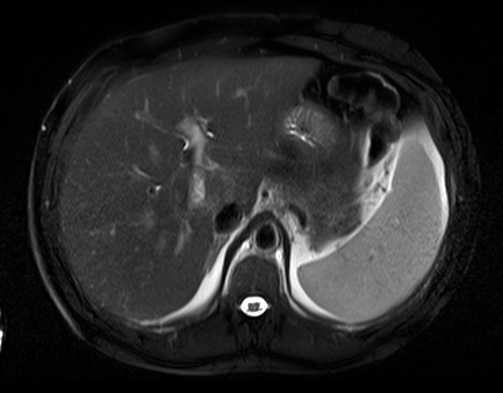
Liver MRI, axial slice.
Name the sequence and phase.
T2 with fat suppression.
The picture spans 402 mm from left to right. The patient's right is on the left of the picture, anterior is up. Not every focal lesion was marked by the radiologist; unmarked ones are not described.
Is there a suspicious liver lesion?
A mass of 70 mm in segment I is seen. It is mildly hyperintense on T2. This slice passes off its center.
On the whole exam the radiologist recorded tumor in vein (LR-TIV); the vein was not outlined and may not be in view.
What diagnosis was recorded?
Recorded as hepatocellular carcinoma.